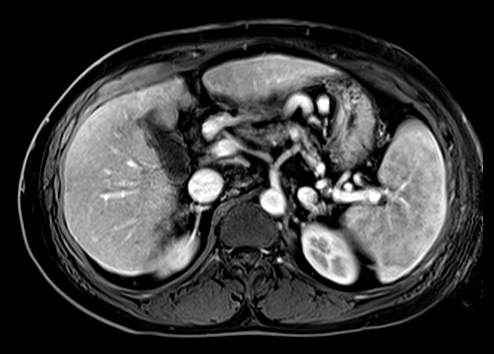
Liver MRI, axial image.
Portal venous phase T1 with fat suppression.
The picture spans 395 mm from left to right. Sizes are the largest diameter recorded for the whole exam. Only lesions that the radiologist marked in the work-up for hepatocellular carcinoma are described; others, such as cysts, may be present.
Findings: This image shows an observation of 6 mm in segment 6. It stays brighter than the liver in the portal venous phase (no washout) and shows no capsule.
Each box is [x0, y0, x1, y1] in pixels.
The observation lies within [92, 236, 97, 241].
Conclusion: On the whole exam it was read as LR-4, probably HCC. The radiologist's working diagnosis was a dysplastic nodule.